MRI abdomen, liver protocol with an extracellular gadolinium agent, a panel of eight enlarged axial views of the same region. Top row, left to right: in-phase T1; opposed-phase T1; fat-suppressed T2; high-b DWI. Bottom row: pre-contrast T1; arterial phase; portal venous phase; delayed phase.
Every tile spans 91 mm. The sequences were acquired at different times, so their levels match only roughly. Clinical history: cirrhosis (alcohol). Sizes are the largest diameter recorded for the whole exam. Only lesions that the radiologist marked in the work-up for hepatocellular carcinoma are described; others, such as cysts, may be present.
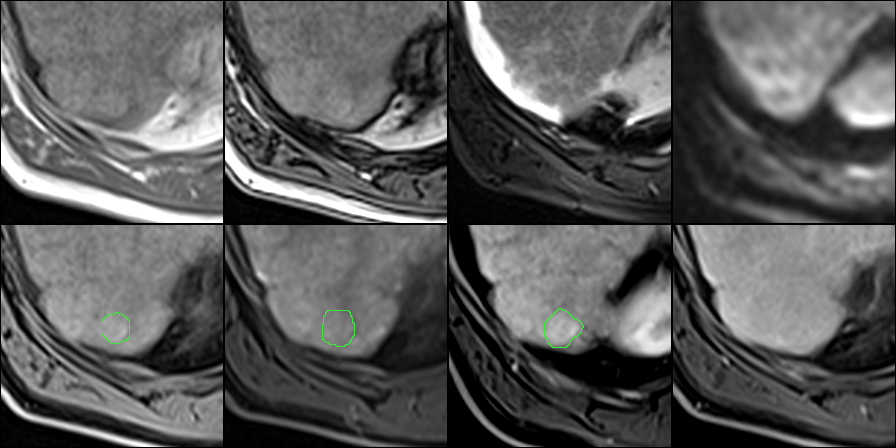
A lesion of 16 mm in segment VII is seen. It is hyperintense on pre-contrast T1. It is hyperintense in the arterial phase. It stays brighter than the liver in the portal venous phase (no washout) and has no enhancing capsule. It cannot be told from the liver on high b-value diffusion or in the delayed phase.
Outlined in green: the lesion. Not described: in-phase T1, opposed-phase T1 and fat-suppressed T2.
LI-RADS category LR-3 (intermediate probability of malignancy). Recorded as a presumed dysplastic nodule; not diagnosed as HCC.